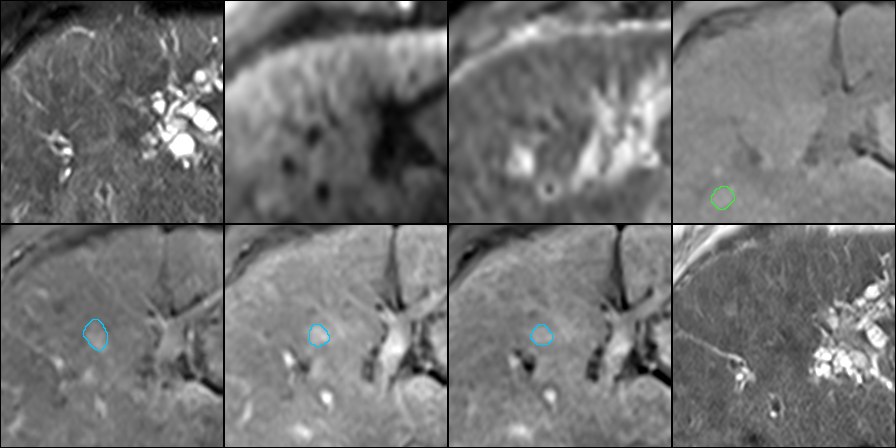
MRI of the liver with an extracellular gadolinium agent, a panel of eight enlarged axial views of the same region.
Top row, left to right: fat-suppressed T2; high-b DWI; ADC map; pre-contrast T1. Bottom row: arterial phase; portal venous phase; delayed phase; T2 HASTE.
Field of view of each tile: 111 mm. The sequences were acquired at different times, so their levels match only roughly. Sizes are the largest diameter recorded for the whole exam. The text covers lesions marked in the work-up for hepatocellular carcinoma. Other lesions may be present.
There is a nodule of 15 mm in segment 4. It is hyperenhancing in the arterial phase. It stays brighter than the liver in the portal venous phase (no washout) and has no enhancing capsule. It is brighter than the liver in the delayed phase. It has no correlate on high b-value diffusion, on the ADC map or on pre-contrast T1. The radiologist also recorded washout in the delayed phase, which is hard to see on these views. There is no restricted diffusion. These views pass off its widest part.
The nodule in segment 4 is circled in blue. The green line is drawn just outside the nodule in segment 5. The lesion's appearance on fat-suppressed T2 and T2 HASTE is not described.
LI-RADS LR-4. The major features alone would give LR-5; the radiologist chose one step lower. Recorded as a presumed dysplastic nodule; not diagnosed as HCC. Another marked finding is a 14 mm nodule in segment 5 (LR-5, HCC by imaging).